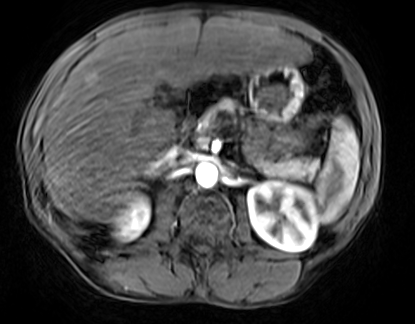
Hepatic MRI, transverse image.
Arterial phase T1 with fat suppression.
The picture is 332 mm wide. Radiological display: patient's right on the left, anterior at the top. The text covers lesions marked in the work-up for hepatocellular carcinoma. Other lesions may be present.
Description: Lesion of 22 mm in segment 5. It shows arterial phase hyperenhancement.
Summary: On the whole exam it was read as LI-RADS LR-5. Tissue diagnosis: poorly differentiated HCC.